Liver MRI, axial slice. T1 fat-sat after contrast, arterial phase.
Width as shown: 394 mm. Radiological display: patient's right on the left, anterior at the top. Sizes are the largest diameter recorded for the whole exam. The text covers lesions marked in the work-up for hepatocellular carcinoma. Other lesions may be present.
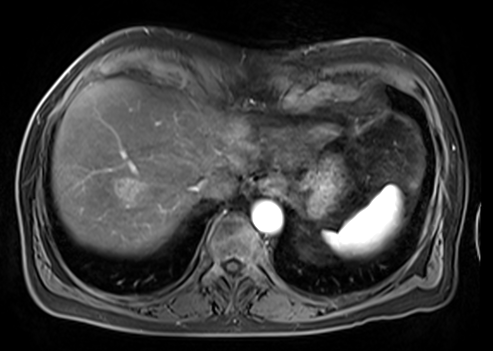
{"findings": "This image shows a 3.0 cm segment 7 lesion. It is hyperenhancing in the arterial phase.", "impression": "Reading of the full exam: LI-RADS LR-5. Biopsy showed poorly differentiated hepatocellular carcinoma."}